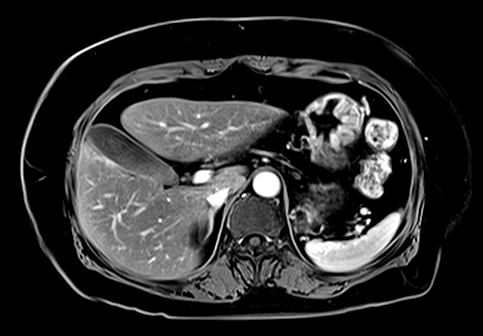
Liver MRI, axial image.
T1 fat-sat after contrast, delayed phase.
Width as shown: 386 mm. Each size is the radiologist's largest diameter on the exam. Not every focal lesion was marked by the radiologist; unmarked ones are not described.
Impression: This patient had no HCC. No cirrhosis was recorded.